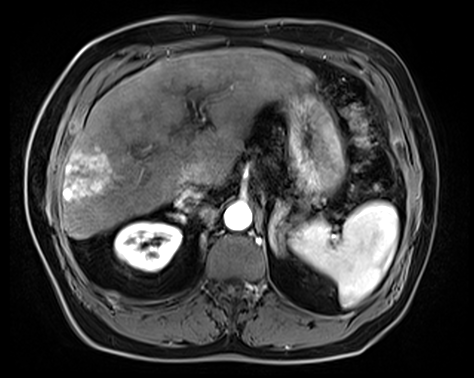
Hepatic MRI, axial image.
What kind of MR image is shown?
Fat-suppressed T1, arterial phase.
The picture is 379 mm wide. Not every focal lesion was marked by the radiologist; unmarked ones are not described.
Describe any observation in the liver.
Lesion of 63 mm in segments V, VI, VII and VIII. It enhances more than the liver in the arterial phase.
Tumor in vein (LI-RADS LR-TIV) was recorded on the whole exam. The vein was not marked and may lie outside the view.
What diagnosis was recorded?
Biopsy showed hepatocellular carcinoma.